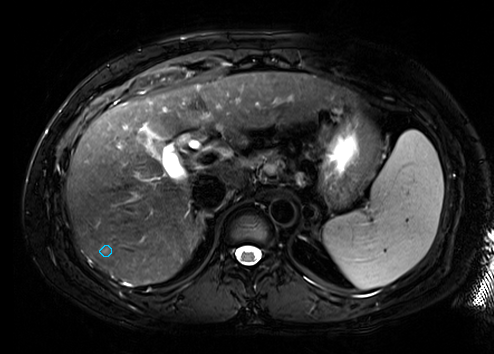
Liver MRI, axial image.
T2 fat-sat.
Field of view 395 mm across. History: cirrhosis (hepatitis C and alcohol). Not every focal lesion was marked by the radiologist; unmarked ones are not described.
There is a 6 mm lesion in segment 6. It is hyperintense on T2.
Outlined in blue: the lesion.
Reading of the full exam: LR-4 (probably HCC). The radiologist's working diagnosis was a dysplastic nodule.